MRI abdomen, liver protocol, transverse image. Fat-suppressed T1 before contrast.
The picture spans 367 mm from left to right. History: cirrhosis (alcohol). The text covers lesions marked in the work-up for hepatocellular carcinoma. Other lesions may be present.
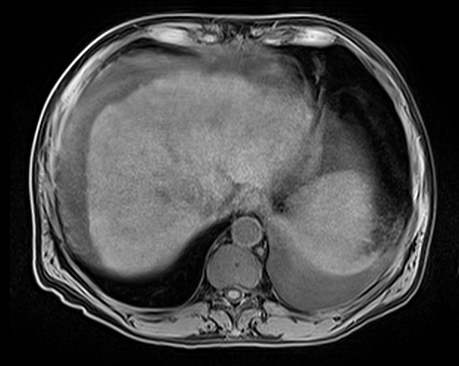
There is a 28 mm segment VIII lesion. It has low signal on pre-contrast T1.
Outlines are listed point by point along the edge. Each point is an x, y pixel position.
The outline of the lesion runs through 189,176 197,178 202,187 203,198 199,205 187,204 181,198 182,181. With all sequences, the radiologist's category is LR-5, definitely HCC. Tissue diagnosis: HCC.